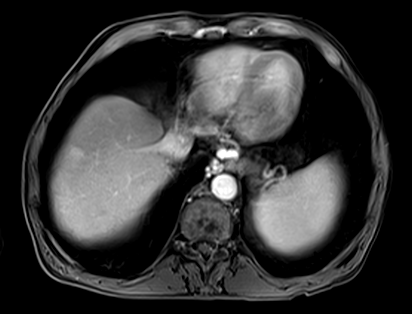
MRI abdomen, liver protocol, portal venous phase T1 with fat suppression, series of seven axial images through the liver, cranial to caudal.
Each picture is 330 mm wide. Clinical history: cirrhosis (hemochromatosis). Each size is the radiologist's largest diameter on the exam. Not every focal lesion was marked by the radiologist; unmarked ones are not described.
Image 1 of 7: A 12 mm nodule in segment VII stays brighter than the liver in the portal venous phase (no washout) and shows no capsule.
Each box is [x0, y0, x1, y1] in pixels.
Bounding box of the nodule in segment VII: [70, 147, 82, 157].
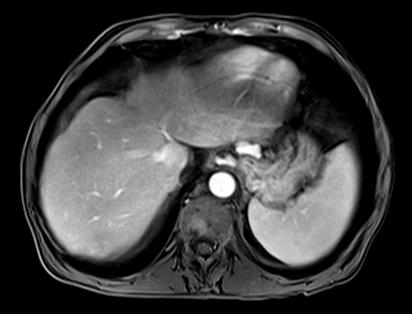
Image 2 of 7
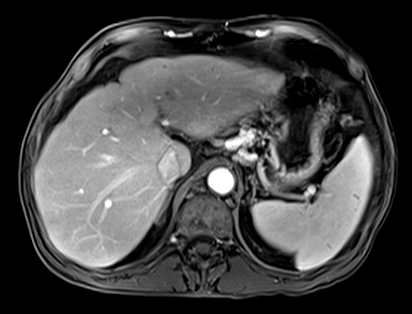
Image 3 of 7
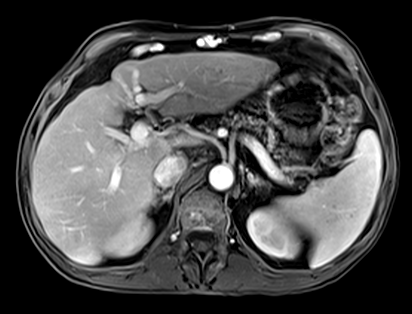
Image 4 of 7
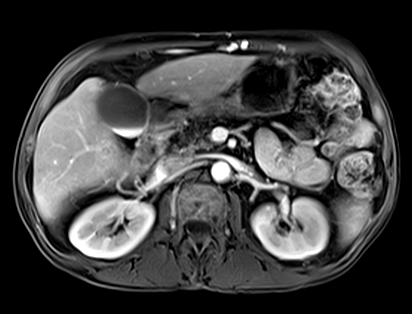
Image 5 of 7: A nodule of 15 mm in segment V shows no washout in the portal venous phase and shows no capsule. Position of the nodule in segment V: [101, 141, 110, 157].
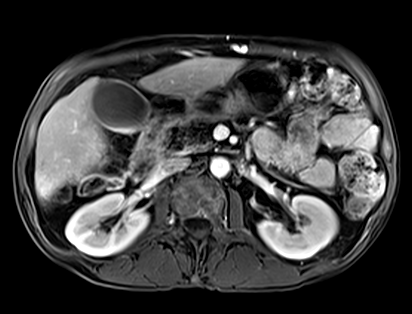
Image 6 of 7
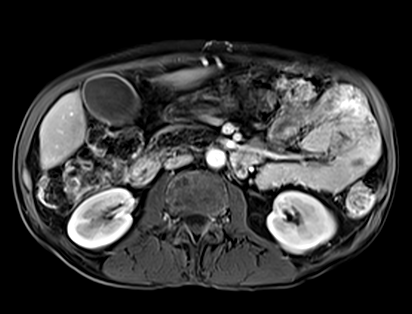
Image 7 of 7
The 10 mm segment VI nodule is not visible in the portal venous phase. Three lesions marked on this exam: 12 mm segment VII nodule, LR-4, presumed dysplastic nodule; nodule of 10 mm in segment VI, LR-4, presumed dysplastic nodule; 15 mm segment V nodule, LR-4, biopsy-proven HCC. Recorded pattern: multiple tumors; Barcelona criteria: early stage. Background liver as recorded for the exam: mild cirrhotic distortion and varices as a sign of portal hypertension.